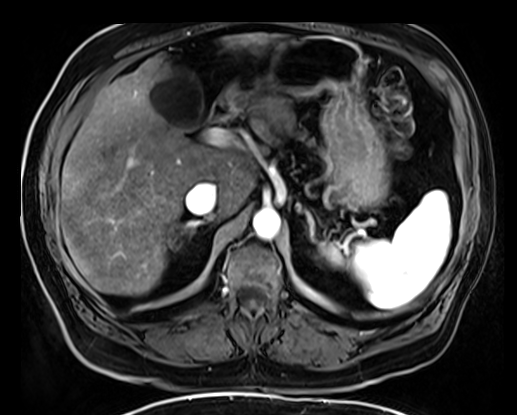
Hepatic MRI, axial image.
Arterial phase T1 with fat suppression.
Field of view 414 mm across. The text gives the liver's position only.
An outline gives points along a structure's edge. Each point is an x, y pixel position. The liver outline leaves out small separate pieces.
The outline of the liver runs through 162,55 164,55 166,62 167,74 152,84 148,89 148,107 155,116 188,142 204,149 233,154 244,160 251,166 253,173 252,183 234,207 227,214 221,216 221,187 218,180 215,178 199,178 190,183 180,195 179,214 167,233 161,270 155,283 150,288 142,292 103,290 85,274 68,242 63,223 63,185 66,163 83,126 95,110 96,103 104,91 117,81 135,74 151,60. A separate part of the liver in this plane: 250,34 264,34 270,40 271,44 263,48 235,47 228,46 225,42 226,39 231,36 246,36.